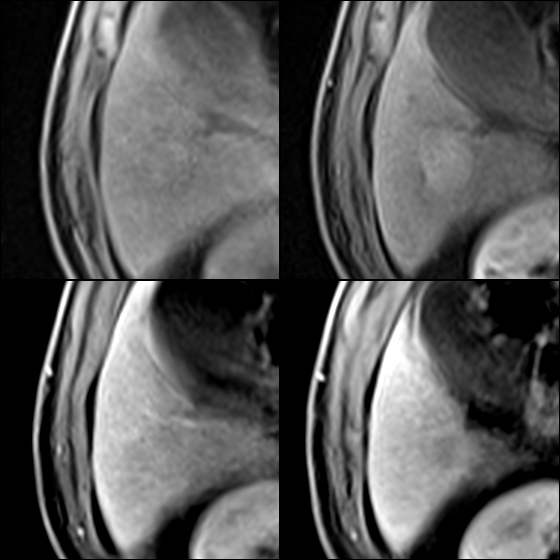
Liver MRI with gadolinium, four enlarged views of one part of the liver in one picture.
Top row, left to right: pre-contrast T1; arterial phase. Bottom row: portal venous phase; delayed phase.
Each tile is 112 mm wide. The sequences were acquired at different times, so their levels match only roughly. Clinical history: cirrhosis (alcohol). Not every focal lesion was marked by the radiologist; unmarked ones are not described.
A 30 mm mass in segment 5 is seen. It has nearly the same signal as the liver on pre-contrast T1. It is hyperenhancing in the arterial phase. It washes out in the delayed phase. These views pass off its widest part.
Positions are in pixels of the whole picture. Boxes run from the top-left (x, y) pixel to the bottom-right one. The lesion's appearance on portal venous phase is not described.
On the delayed phase tile, the mass lies within (431, 428) to (466, 466). LI-RADS category LR-5 (definitely HCC). HCC by imaging criteria.